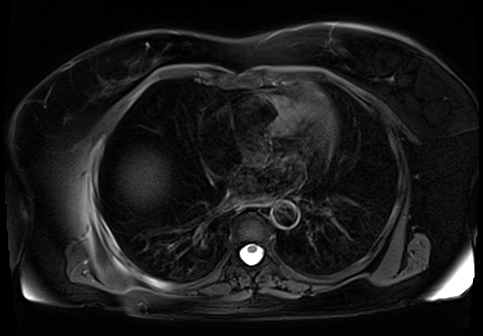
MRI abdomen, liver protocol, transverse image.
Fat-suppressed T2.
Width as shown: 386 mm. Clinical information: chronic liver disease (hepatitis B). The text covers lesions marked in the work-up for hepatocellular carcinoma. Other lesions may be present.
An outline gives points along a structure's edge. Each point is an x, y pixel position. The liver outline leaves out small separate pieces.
The outline of the liver runs through 142,150 157,151 166,162 167,170 169,172 169,188 167,190 167,196 161,203 152,207 133,199 127,191 124,179 124,170 127,162 136,153.